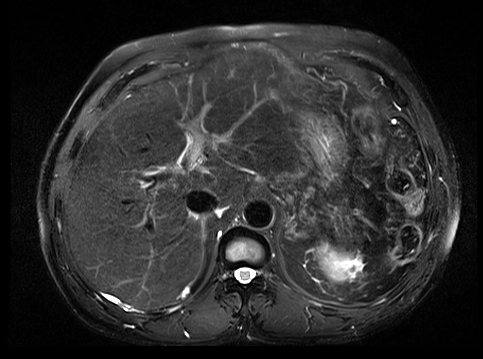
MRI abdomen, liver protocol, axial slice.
T2 fat-sat.
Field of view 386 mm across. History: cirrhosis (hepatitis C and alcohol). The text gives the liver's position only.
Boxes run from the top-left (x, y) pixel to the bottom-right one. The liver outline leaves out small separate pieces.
Bounding box of the liver: (65, 55) to (296, 303).